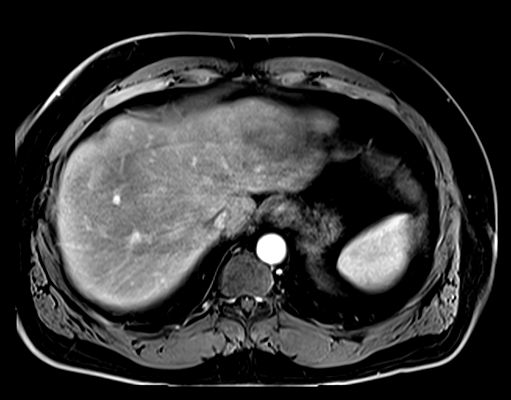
Liver MRI, axial image.
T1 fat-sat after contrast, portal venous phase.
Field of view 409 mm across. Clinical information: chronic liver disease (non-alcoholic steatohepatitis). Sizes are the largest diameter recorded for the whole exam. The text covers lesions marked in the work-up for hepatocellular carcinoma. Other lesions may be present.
Conclusion: No HCC was found on this exam.
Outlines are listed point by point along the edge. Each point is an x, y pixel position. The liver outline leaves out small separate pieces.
The liver's border passes through 256,99 265,99 273,102 290,112 299,113 301,115 322,115 329,119 331,129 325,140 325,151 320,164 315,170 299,186 293,189 247,190 244,197 248,199 253,206 247,216 235,228 226,234 227,227 230,222 230,213 226,209 221,208 213,214 208,219 208,226 217,234 215,239 192,260 192,262 166,290 150,301 141,304 107,303 81,287 74,279 63,260 62,245 60,243 60,209 62,207 63,184 77,153 84,146 99,137 115,121 125,116 136,116 145,120 154,121 179,121 182,118 200,110 225,107 229,104 254,101.